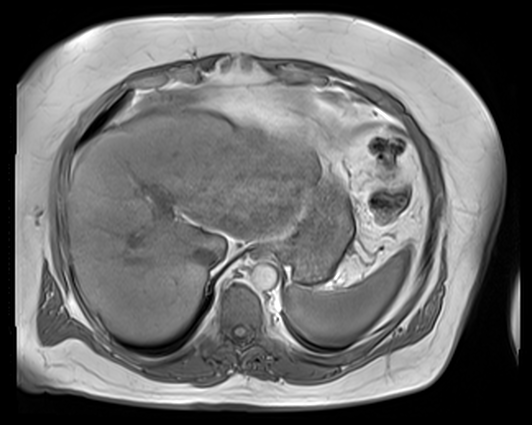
MRI of the liver, axial image.
Pre-contrast T1, fat suppression incomplete.
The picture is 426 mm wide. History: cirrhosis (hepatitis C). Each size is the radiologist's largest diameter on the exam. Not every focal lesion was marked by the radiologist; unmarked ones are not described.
No HCC was found on this exam.